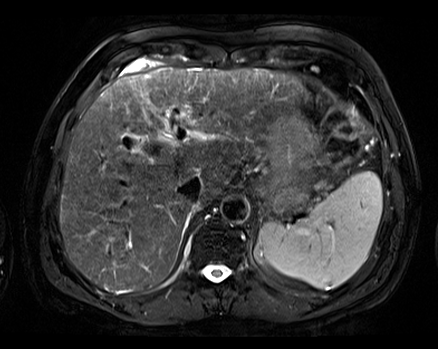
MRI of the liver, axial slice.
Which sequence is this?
T2 fat-sat.
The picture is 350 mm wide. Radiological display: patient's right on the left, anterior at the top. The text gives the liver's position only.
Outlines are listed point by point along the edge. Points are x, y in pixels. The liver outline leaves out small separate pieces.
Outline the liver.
The outline of the liver runs through 177,69 213,72 235,72 241,70 274,72 293,77 301,91 308,97 281,113 251,139 239,138 232,139 227,142 229,145 234,147 237,152 237,166 234,171 226,177 217,191 204,205 198,206 204,189 204,181 199,175 190,175 175,187 174,194 177,197 190,202 191,205 179,230 176,250 169,266 153,283 103,284 96,281 83,271 75,262 65,229 63,194 66,173 70,164 75,137 78,133 82,120 88,112 106,92 118,83 124,79 143,77 155,71.